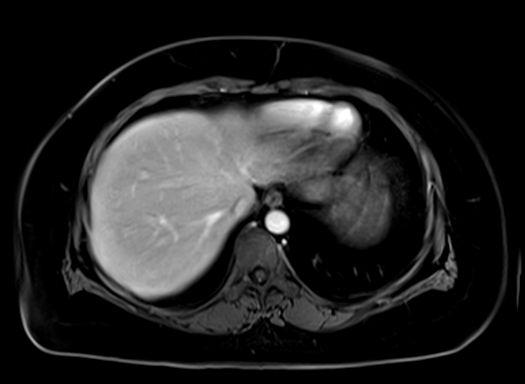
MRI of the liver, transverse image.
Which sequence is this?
Portal venous phase T1 with fat suppression.
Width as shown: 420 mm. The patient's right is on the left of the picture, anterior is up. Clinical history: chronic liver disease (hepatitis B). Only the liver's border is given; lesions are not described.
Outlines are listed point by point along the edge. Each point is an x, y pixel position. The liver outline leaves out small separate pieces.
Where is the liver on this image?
Liver outline: 230,108 245,110 251,115 258,117 291,151 296,160 298,173 295,174 291,170 276,171 266,180 260,191 260,197 257,205 232,230 224,251 199,281 196,281 184,288 177,289 171,293 158,294 152,299 141,299 118,279 113,269 103,261 94,249 90,240 90,176 92,171 105,150 122,131 126,130 130,126 140,123 151,115 161,115 167,112 180,112 182,110 192,110 194,112 215,112 217,110 228,110.